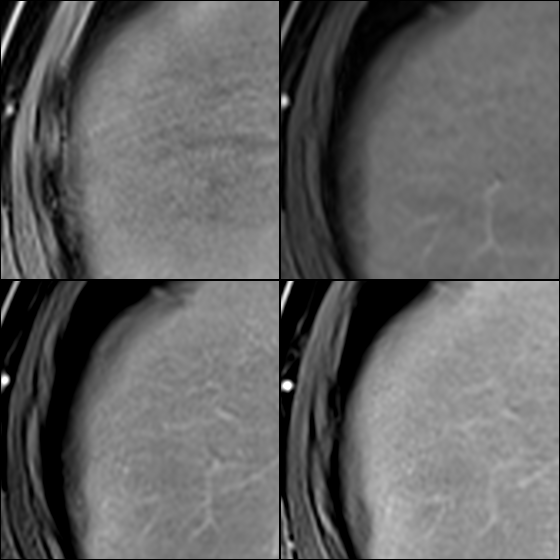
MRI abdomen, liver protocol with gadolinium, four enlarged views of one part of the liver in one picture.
Top row, left to right: pre-contrast T1; early post-contrast T1. Bottom row: portal venous phase; delayed phase.
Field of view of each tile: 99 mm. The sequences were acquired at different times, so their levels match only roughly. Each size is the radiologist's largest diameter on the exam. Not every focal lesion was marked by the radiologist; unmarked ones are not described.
Conclusion: No hepatocellular carcinoma was diagnosed in this patient. The liver is cirrhotic.